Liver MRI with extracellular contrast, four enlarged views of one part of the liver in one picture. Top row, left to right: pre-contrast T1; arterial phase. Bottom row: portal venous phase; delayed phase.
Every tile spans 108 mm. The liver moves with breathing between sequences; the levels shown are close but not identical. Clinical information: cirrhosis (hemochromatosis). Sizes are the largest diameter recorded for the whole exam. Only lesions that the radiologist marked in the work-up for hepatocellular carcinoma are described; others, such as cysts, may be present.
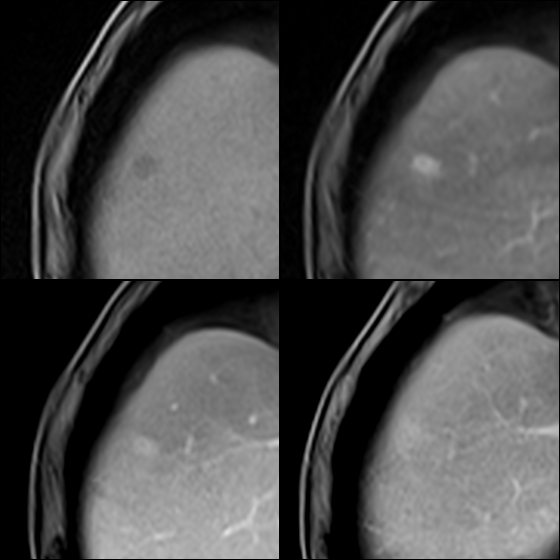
This image shows a 1.2 cm segment 7 observation. It has low signal on pre-contrast T1. It is hyperenhancing in the arterial phase. It shows no washout in the portal venous phase and has no enhancing capsule. It is not visible in the delayed phase.
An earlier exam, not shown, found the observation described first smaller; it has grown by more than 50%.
LI-RADS LR-4. The major features alone would give LR-5; the radiologist chose one step lower. Recorded as a presumed dysplastic nodule; not diagnosed as HCC.